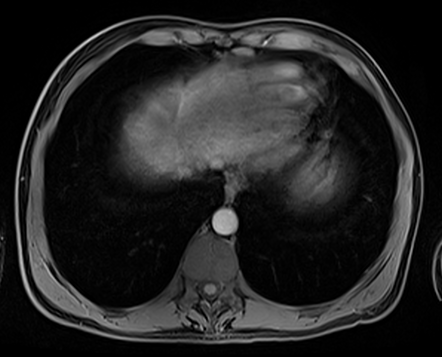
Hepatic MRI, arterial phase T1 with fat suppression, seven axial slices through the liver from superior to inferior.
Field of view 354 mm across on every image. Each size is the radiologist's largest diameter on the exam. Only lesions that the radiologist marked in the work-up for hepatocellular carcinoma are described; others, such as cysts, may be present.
(1/7)
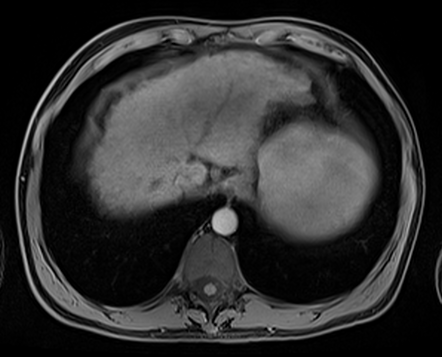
(2/7)
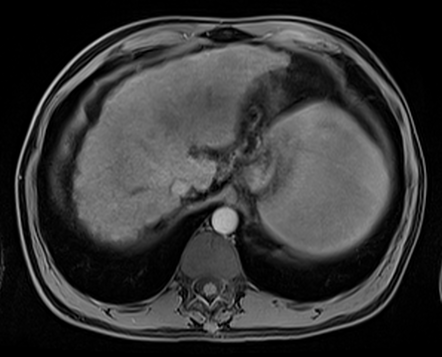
(3/7)
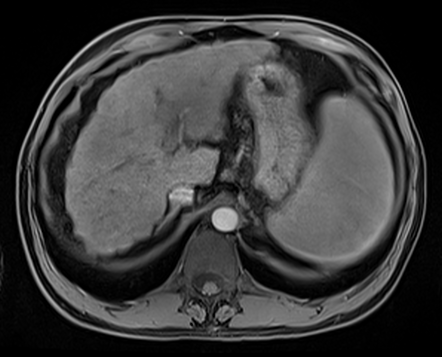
(4/7)
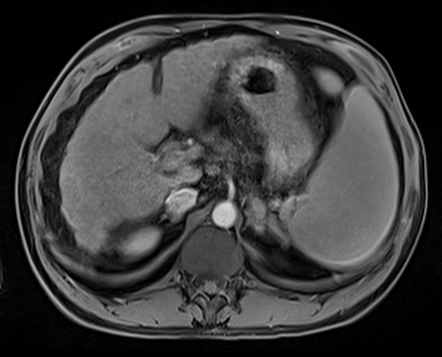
(5/7)
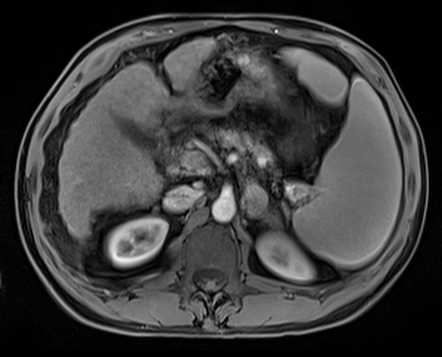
(6/7)
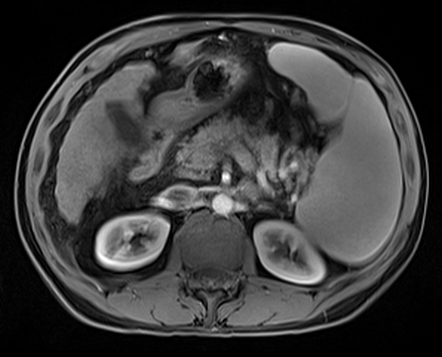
(7/7)
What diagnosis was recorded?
No hepatocellular carcinoma was diagnosed in this patient. Background: cirrhosis.